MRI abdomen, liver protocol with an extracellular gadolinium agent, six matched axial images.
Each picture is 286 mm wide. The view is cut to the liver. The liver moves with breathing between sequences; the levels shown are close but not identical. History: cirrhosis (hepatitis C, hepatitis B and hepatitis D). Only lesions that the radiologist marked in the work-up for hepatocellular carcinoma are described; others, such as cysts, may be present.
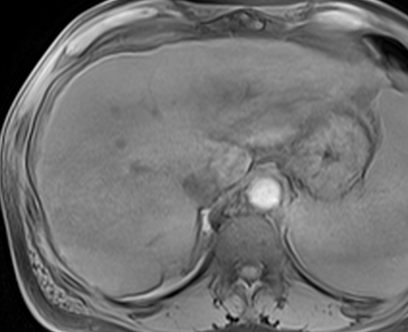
(1/6) Unenhanced T1 fat-sat. The 18 mm segment 7 observation has no correlate on pre-contrast T1.
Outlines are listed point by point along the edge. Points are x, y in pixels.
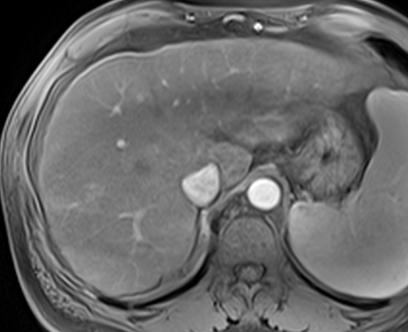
(2/6) T1 fat-sat after contrast, arterial phase. The observation in segment 7 is brighter than the liver in the arterial phase. The outline of the observation in segment 7 runs through (90, 183) (101, 185) (103, 187) (103, 194) (98, 198) (88, 198) (85, 195) (85, 186).
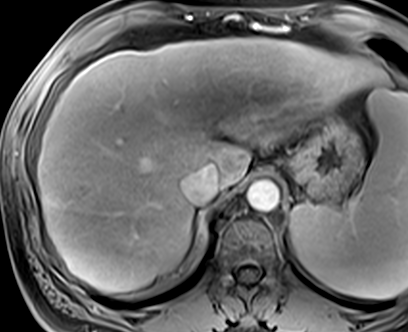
(3/6) Fat-suppressed T1, portal venous phase. The observation in segment 7 shows subtle washout in the portal venous phase. The outline of the observation in segment 7 runs through (82, 183) (93, 183) (98, 187) (98, 193) (95, 196) (83, 198) (78, 193) (78, 187).
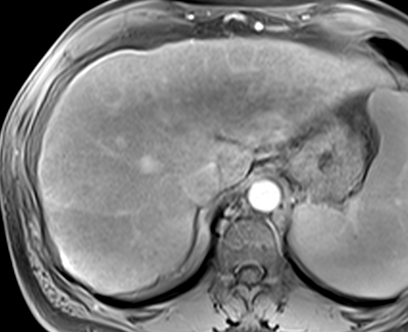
(4/6) Fat-suppressed T1, delayed phase. The observation in segment 7 is partly darker than the liver in the delayed phase (subtle washout). The outline of the observation in segment 7 runs through (83, 182) (95, 182) (99, 184) (99, 192) (91, 198) (83, 198) (81, 195) (81, 184).
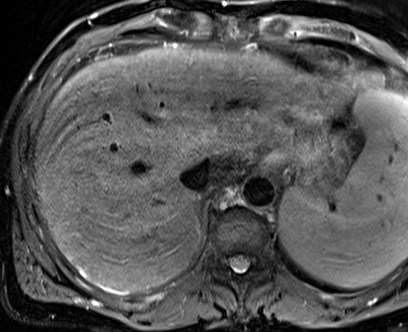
(5/6) T2 fat-sat. The observation in segment 7 is not visible on T2.
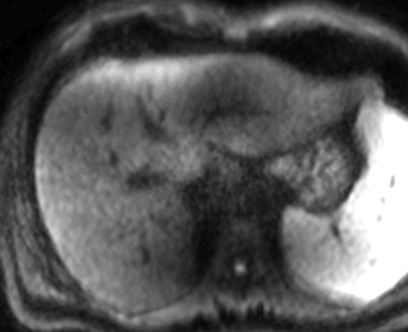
(6/6) Diffusion-weighted, high b-value (b = 600). The observation in segment 7 cannot be told from the liver on high b-value diffusion.
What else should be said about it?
The radiologist also recorded an enhancing capsule.
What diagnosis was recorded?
18 mm observation in segment 7. LR-5, definitely HCC. HCC by imaging criteria. A further 12 mm observation in segment 4 is also in view (LR-5, HCC by imaging).